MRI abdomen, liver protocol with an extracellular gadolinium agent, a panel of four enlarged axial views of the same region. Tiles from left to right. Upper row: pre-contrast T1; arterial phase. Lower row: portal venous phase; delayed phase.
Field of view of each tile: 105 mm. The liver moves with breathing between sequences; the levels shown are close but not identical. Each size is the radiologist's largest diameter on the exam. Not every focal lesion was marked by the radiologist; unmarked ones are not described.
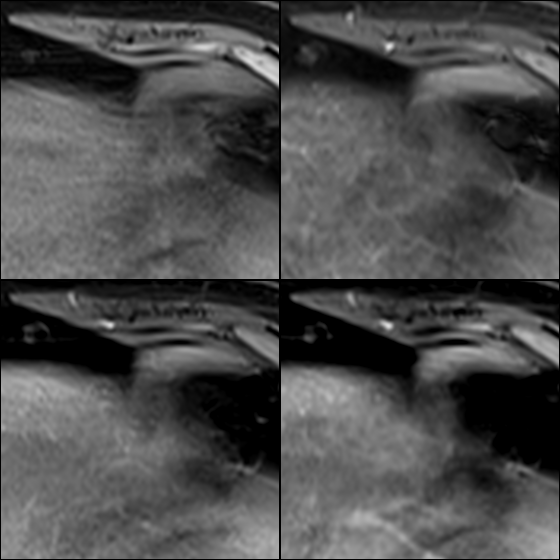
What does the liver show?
This patient had no HCC. Background: cirrhosis.